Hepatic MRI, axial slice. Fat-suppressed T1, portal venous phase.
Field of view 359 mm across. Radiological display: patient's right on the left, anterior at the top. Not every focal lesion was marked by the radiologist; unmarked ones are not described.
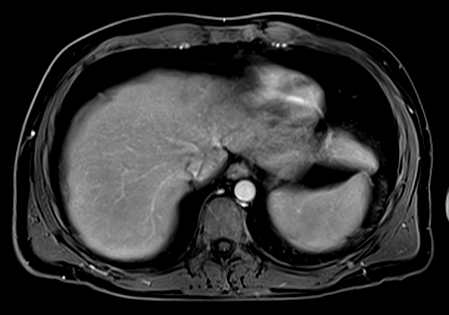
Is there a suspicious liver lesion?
No hepatocellular carcinoma was diagnosed in this patient. The liver is cirrhotic.